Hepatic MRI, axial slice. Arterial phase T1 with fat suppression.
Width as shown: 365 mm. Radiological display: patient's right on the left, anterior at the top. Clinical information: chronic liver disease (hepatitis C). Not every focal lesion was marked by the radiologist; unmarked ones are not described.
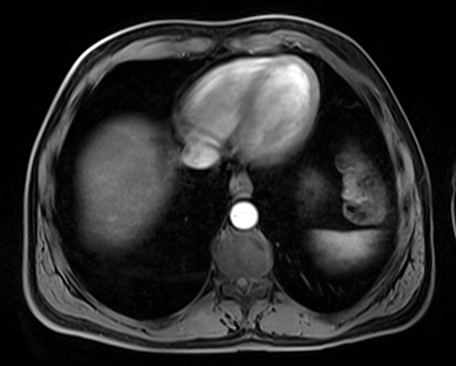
Summary: No hepatocellular carcinoma was diagnosed in this patient.
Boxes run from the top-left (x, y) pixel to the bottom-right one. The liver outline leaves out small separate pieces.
The liver lies within (75, 112) to (177, 256).